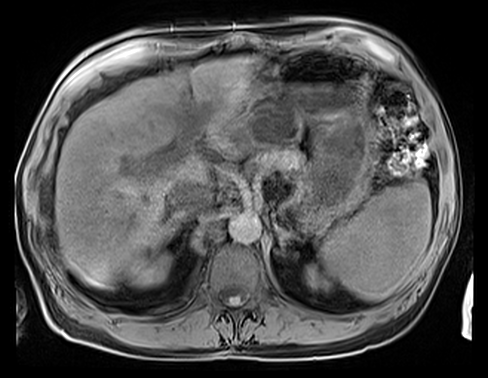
Liver MRI, axial image.
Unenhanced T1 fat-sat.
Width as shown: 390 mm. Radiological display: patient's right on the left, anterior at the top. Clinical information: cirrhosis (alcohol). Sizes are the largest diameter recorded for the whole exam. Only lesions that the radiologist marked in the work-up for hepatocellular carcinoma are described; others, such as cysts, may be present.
IMPRESSION: This patient had no HCC.